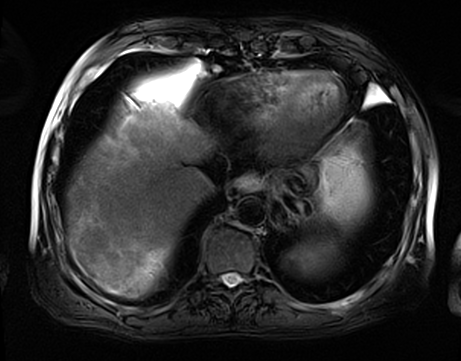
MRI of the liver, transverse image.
T2 with fat suppression.
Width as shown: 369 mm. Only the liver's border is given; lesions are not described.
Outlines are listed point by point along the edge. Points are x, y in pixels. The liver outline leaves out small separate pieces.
Liver outline: 155,99 168,102 174,111 174,114 180,120 206,126 215,135 216,143 212,150 212,154 209,157 200,162 182,163 186,167 195,169 209,183 212,189 202,200 189,210 178,230 177,236 169,245 155,250 144,261 117,279 97,279 82,267 68,239 68,186 80,160 102,138 111,126 127,115 137,111 146,103.